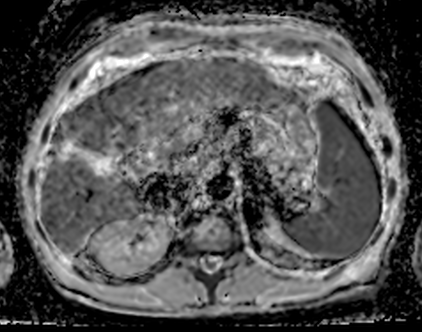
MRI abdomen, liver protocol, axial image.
Apparent diffusion coefficient map.
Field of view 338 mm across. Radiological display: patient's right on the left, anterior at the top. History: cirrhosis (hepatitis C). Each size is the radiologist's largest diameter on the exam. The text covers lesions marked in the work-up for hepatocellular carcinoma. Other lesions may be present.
Reading: This image shows a 2.9 cm segment 5 nodule. It is visible on the ADC map.
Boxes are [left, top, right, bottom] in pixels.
The nodule lies within [71, 156, 95, 185].
Summary: Reading of the full exam: LI-RADS category LR-5 (definitely HCC). Biopsy showed well differentiated hepatocellular carcinoma.